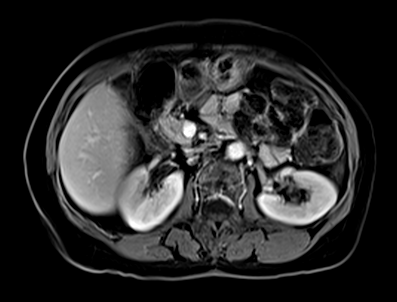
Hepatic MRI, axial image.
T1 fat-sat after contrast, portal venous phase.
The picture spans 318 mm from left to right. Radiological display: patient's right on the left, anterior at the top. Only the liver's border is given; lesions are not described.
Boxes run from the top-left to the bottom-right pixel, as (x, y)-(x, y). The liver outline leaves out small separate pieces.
The liver lies within (60, 84)-(138, 214).